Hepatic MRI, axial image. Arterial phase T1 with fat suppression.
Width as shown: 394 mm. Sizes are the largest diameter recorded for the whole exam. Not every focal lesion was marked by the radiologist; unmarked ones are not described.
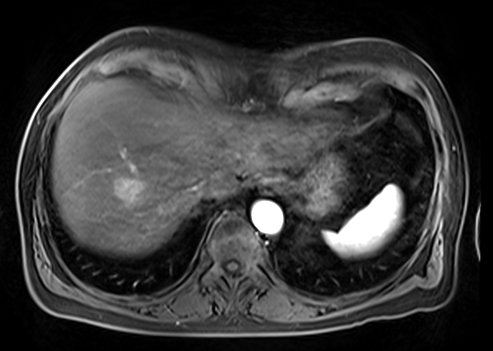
FINDINGS: Lesion of 30 mm in segment 7. It shows arterial phase hyperenhancement.
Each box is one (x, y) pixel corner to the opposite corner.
Bounding box of the lesion: (116, 181) to (147, 204).
Conclusion: With all sequences, the radiologist's category is LI-RADS category LR-5 (definitely HCC). Biopsy showed poorly differentiated hepatocellular carcinoma.